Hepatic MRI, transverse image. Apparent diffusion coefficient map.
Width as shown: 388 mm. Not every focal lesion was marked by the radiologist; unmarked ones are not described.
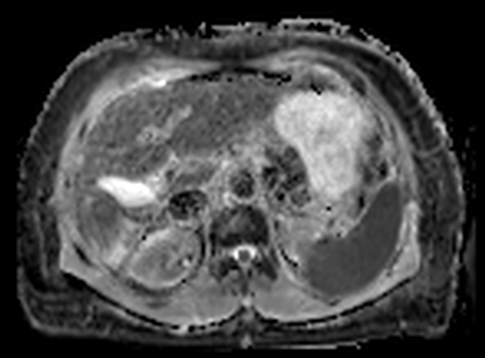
- Findings: A 3.0 cm lesion in segment 5 is seen. It can be seen on the ADC map. It is cut away from its widest part here.
- Impression: On the whole exam it was read as LI-RADS LR-5. Tissue diagnosis: well differentiated HCC.